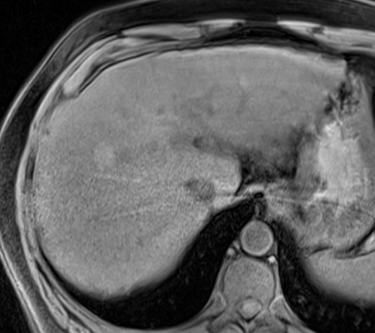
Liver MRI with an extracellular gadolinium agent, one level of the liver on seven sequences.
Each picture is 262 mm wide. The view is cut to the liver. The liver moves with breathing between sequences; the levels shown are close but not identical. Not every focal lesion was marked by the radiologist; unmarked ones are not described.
Image 1 of 7: Pre-contrast T1 with fat suppression. A segment 8 lesion is about isointense to the liver on pre-contrast T1.
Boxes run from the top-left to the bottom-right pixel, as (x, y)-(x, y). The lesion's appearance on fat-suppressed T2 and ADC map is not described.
The lesion lies within (79, 151)-(109, 178).
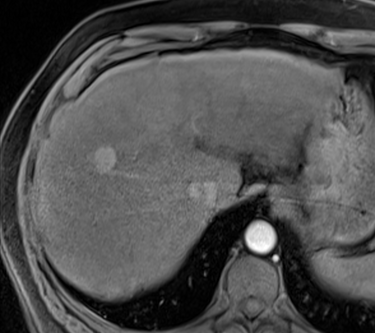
Image 2 of 7: Fat-suppressed T1, arterial phase. The lesion shows arterial phase hyperenhancement. Position of the lesion: (84, 147)-(115, 174).
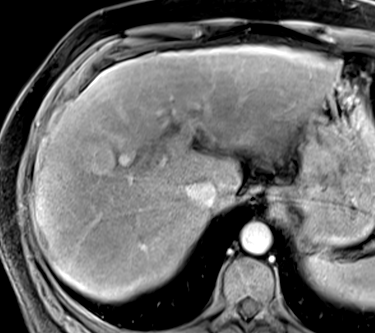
Image 3 of 7: Fat-suppressed T1, portal venous phase. The lesion is about isointense to the liver in the portal venous phase. The lesion lies within (82, 148)-(112, 175).
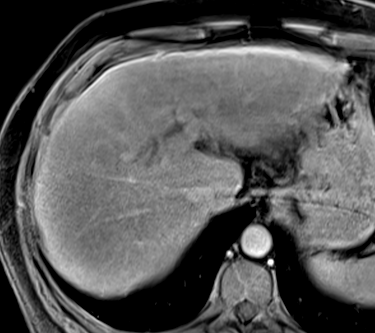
Image 4 of 7: T1 fat-sat after contrast, delayed phase. The lesion is partly darker than the liver in the delayed phase (subtle washout). The lesion lies within (80, 151)-(111, 178).
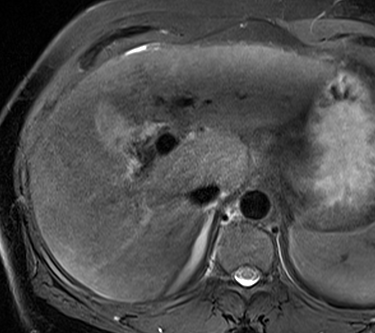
Image 5 of 7: T2 fat-sat.
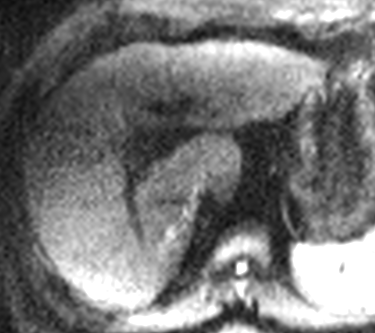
Image 6 of 7: Diffusion-weighted, high b-value (b = 600 s/mm²). The lesion is not visible on high b-value diffusion.
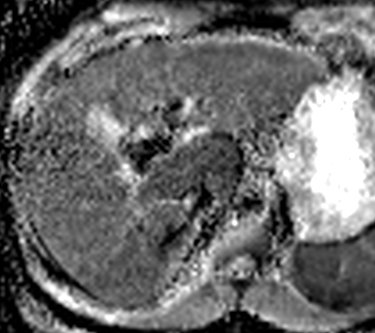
Image 7 of 7: ADC map.
FINDINGS: The radiologist also recorded an enhancing capsule.
Summary: Segment 8 lesion. LI-RADS category LR-5 (definitely HCC). HCC by imaging criteria.